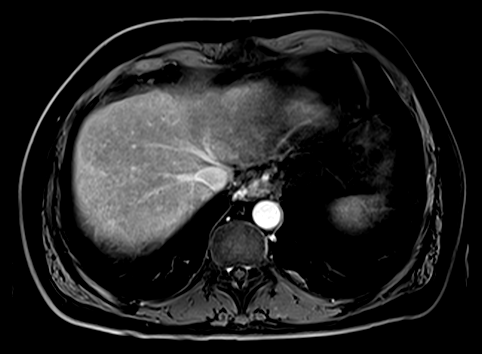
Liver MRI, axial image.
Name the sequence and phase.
Delayed phase T1 with fat suppression.
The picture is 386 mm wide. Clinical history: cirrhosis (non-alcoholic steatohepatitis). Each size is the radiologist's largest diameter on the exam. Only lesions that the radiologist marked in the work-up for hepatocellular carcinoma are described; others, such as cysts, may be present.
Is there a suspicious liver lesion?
This image shows a lesion of 12 mm in segment 4. It is about isointense to the liver in the delayed phase and has an enhancing capsule. Washout in the delayed phase was recorded for this lesion and is subtle at most on this image.
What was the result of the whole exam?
With all sequences, the radiologist's category is LI-RADS LR-5. Diagnosed as hepatocellular carcinoma on imaging.